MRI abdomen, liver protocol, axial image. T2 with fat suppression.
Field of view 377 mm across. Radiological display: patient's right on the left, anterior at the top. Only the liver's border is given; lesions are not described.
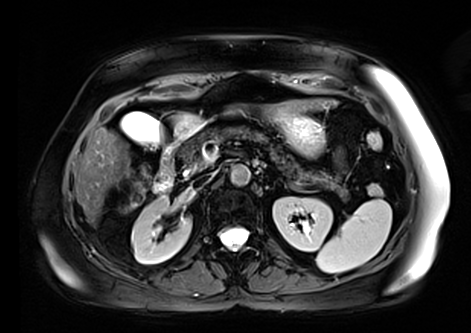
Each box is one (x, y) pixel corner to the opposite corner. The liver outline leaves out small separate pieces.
Bounding box of the liver: (79, 130) to (126, 223). A separate part of the liver in this plane: (265, 101) to (338, 115).